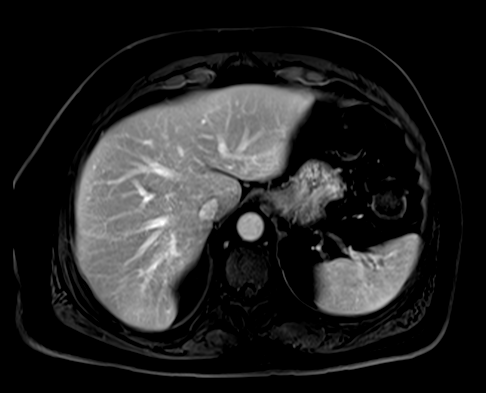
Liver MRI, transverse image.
Fat-suppressed T1, delayed phase.
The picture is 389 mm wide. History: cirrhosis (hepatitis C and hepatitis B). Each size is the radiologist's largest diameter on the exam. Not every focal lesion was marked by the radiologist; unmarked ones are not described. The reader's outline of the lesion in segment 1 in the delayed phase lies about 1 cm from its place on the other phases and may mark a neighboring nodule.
Description: Lesion in segment 1. It is about isointense to the liver in the delayed phase.